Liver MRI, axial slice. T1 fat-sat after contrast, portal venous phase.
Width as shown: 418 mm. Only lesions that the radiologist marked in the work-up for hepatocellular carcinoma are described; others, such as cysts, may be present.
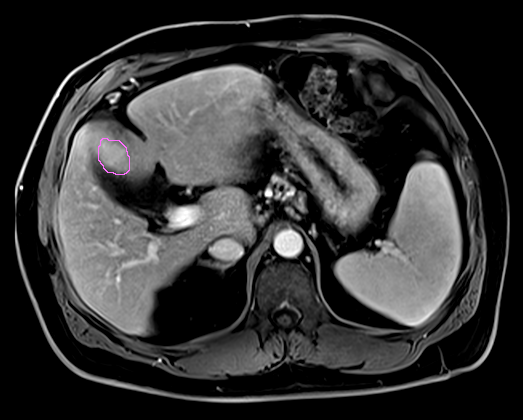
FINDINGS: There is a 3.2 cm segment IV mass. It remains hyperintense to the liver in the portal venous phase without washout.
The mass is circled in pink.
Conclusion: On the whole exam it was read as LR-5 (definitely HCC). Diagnosed as hepatocellular carcinoma on imaging.